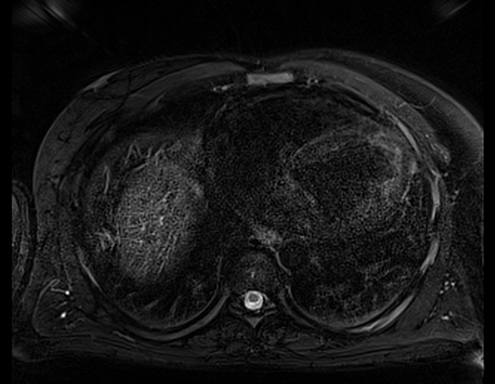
Hepatic MRI, fat-suppressed T2, series of seven axial images through the liver, cranial to caudal.
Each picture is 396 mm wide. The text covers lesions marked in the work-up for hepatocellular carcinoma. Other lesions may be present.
(1/7)
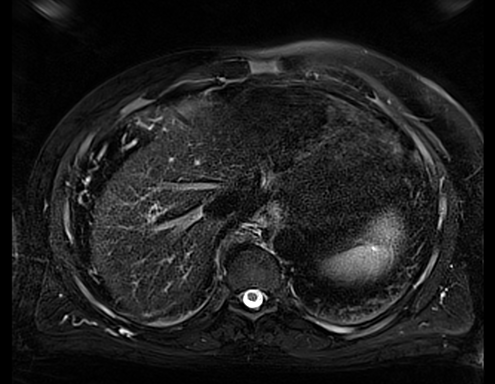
(2/7)
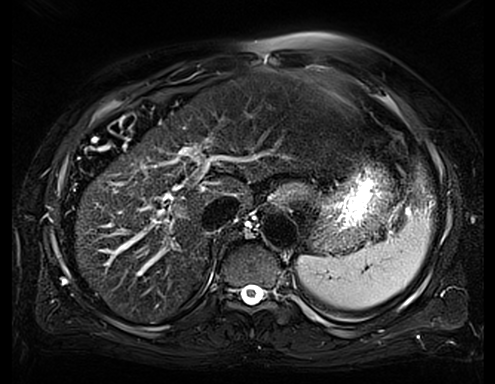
(3/7) A 21 mm lesion in segment 6 is slightly brighter than the liver on T2.
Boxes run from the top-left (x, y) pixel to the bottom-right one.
Position of the lesion: (172, 204) to (185, 217).
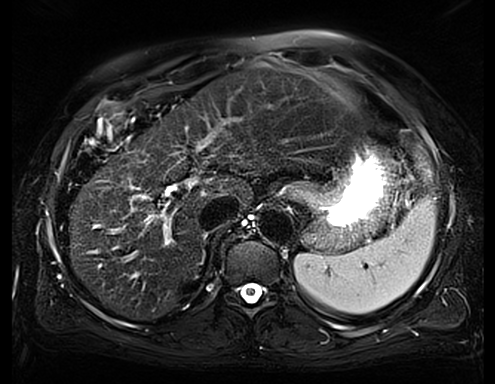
(4/7)
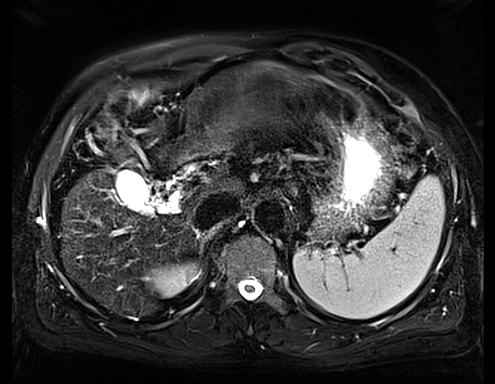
(5/7)
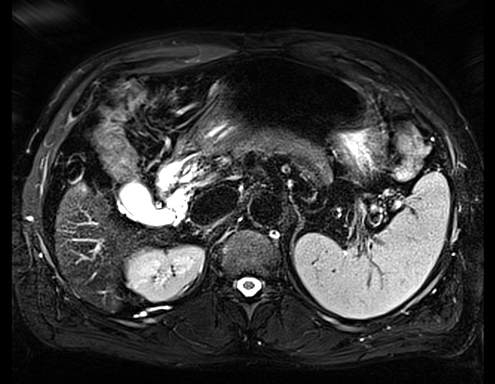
(6/7)
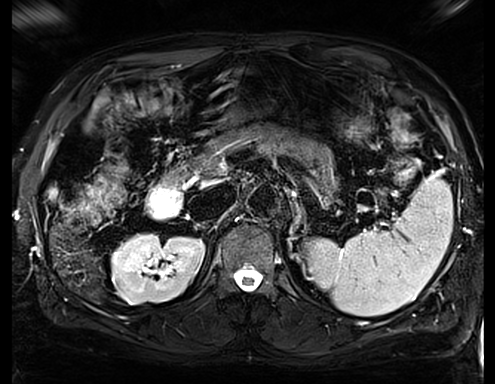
(7/7)
Conclusion: One lesion marked on this exam: lesion of 21 mm in segment 6, LR-5, biopsy-proven HCC. Single tumor, early stage by the Barcelona criteria. Background: cirrhosis. The radiologist recorded moderate cirrhotic distortion and varices as a sign of portal hypertension.